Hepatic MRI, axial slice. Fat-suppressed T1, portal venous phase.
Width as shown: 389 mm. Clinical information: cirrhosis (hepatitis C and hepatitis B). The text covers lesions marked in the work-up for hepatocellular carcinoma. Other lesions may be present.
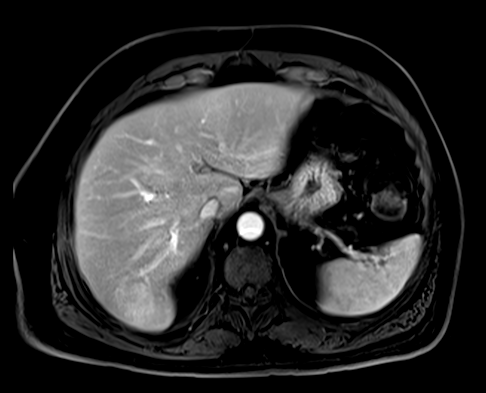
50 mm mass in segments VI and VII. It remains hyperintense to the liver in the portal venous phase without washout. This slice passes off its center. The radiologist also recorded an enhancing capsule in the portal venous phase. This image shows a 14 mm segment I nodule. It stays brighter than the liver in the portal venous phase (no washout) and has no enhancing capsule. This slice passes off its center.
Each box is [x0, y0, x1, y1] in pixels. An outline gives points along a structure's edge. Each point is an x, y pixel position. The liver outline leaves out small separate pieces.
Bounding box of the mass in segments VI and VII: [120, 286, 151, 319]. Position of the nodule in segment I: [225, 188, 235, 193].
The outline of the liver runs through 245,87 274,87 301,93 300,107 282,135 276,168 264,174 246,174 216,165 205,156 200,158 199,166 196,169 198,173 230,178 238,190 238,195 234,201 228,204 218,196 208,196 195,204 193,220 197,225 208,226 208,229 192,253 163,278 163,286 171,300 172,307 172,315 168,325 162,328 146,328 118,317 101,302 81,261 81,251 78,243 78,192 87,160 95,147 118,124 139,111 159,105 187,101 220,90 243,89.